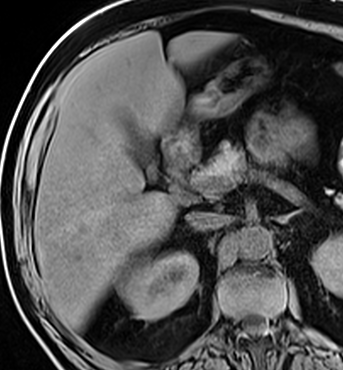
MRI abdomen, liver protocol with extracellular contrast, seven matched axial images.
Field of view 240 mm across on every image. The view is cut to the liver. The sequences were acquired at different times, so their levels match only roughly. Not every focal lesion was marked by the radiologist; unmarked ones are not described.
(1/7) Unenhanced T1 fat-sat.
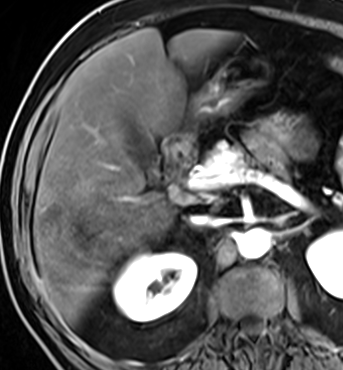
(2/7) Arterial phase T1 with fat suppression.
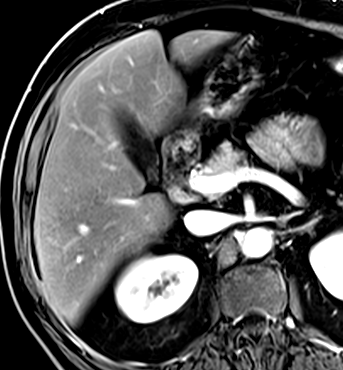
(3/7) Portal venous phase T1 with fat suppression.
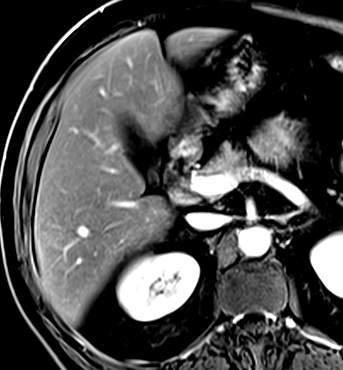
(4/7) Delayed phase T1 with fat suppression.
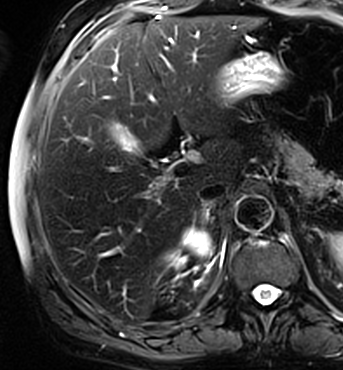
(5/7) Fat-suppressed T2.
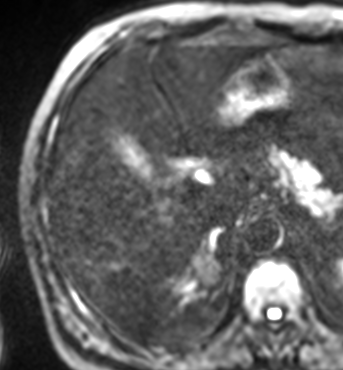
(6/7) Diffusion-weighted, high b-value (b = 800).
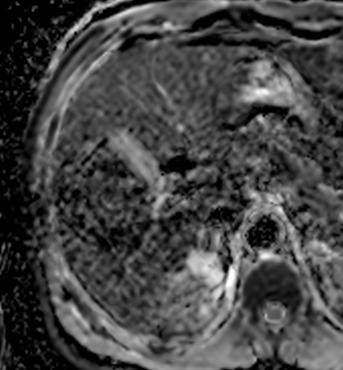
(7/7) ADC map.
Conclusion: No hepatocellular carcinoma was diagnosed in this patient. Background: cirrhosis.